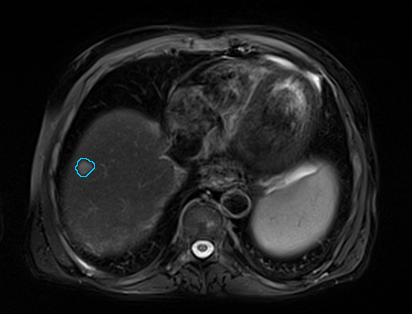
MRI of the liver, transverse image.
T2 fat-sat.
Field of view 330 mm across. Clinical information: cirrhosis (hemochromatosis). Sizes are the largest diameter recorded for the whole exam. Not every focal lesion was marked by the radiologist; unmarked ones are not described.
An observation of 12 mm in segment VII is seen. It is brighter than the liver on T2.
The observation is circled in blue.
Reading of the full exam: LI-RADS category LR-4 (probably HCC). The radiologist's working diagnosis was a dysplastic nodule.